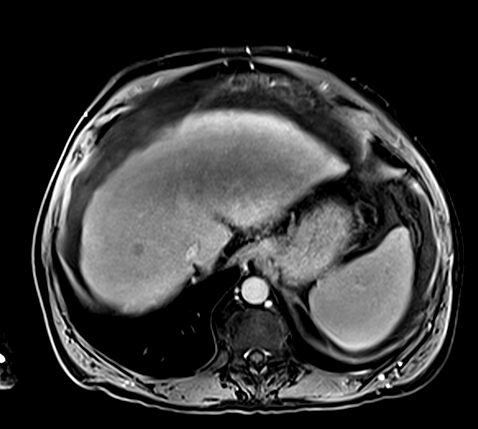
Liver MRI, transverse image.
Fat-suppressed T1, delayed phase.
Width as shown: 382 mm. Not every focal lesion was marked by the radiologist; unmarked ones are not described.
Reading: There is an observation of 15 mm in segment 7. It is darker than the liver in the delayed phase (washout). The radiologist also recorded an enhancing capsule in the delayed phase.
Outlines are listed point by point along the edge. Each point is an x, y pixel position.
Outline of the observation: 135,242 140,242 144,246 144,253 142,255 135,255 130,252 129,248 132,243.
Conclusion: On the whole exam it was read as LI-RADS LR-5. Biopsy: moderately differentiated hepatocellular carcinoma.